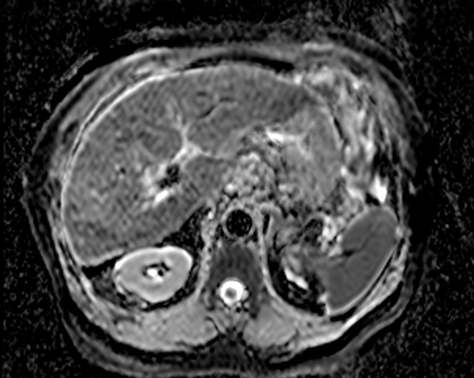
MRI of the liver, axial image.
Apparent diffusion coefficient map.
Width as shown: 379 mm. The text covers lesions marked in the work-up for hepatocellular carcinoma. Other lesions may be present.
- Findings: There is a mass of 63 mm in segments V, VI, VII and VIII. It can be seen on the ADC map. It is cut away from its widest part here.
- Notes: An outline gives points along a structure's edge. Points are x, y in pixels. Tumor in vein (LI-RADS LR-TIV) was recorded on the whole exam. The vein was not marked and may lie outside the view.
- Position: Outline of the mass: (75, 184) (90, 188) (99, 199) (104, 199) (110, 204) (114, 210) (112, 215) (104, 220) (96, 220) (94, 222) (76, 222) (69, 210) (69, 197).
- Impression: Biopsy: hepatocellular carcinoma.